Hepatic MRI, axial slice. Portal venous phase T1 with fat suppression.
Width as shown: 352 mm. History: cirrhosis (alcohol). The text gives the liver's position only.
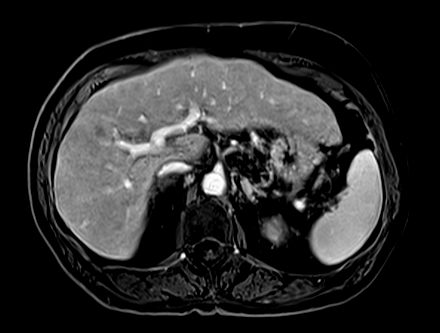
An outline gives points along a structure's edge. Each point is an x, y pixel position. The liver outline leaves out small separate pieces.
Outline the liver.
The outline of the liver runs through 184,63 247,63 254,65 281,86 319,99 331,111 341,140 329,142 307,126 273,120 224,122 218,123 213,128 206,116 206,108 199,101 193,101 190,104 190,111 184,119 156,132 150,141 114,141 113,145 116,148 126,151 127,158 134,158 141,154 150,154 168,148 187,136 206,136 206,144 195,160 166,160 156,170 141,199 143,224 134,247 126,257 111,257 94,249 82,239 59,208 60,151 63,141 81,111 102,93 117,87 148,80 167,68 173,68.